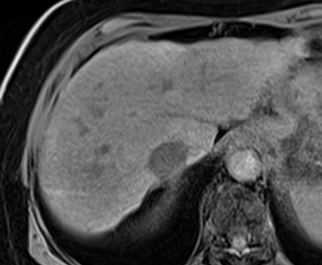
MRI of the liver with gadolinium, six axial images at one level of the liver.
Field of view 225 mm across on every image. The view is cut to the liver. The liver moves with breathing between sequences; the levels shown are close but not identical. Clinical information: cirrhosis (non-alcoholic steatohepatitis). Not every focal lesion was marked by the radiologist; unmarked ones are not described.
Image 1 of 6: Unenhanced T1 fat-sat. A 1.6 cm nodule in segment 4 is slightly brighter than the liver on pre-contrast T1.
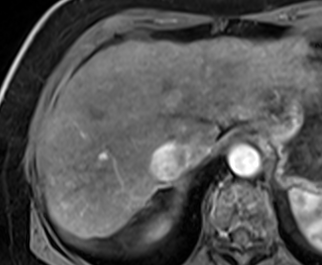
Image 2 of 6: Arterial phase T1 with fat suppression. The nodule is hyperintense in the arterial phase.
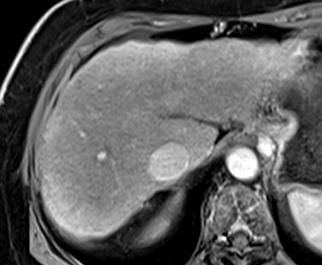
Image 3 of 6: Fat-suppressed T1, portal venous phase. The nodule has no correlate in the portal venous phase.
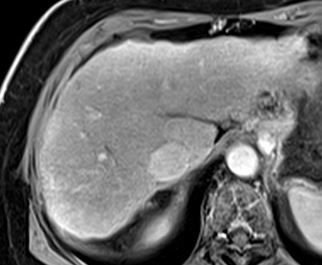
Image 4 of 6: Fat-suppressed T1, delayed phase. The nodule is not visible in the delayed phase.
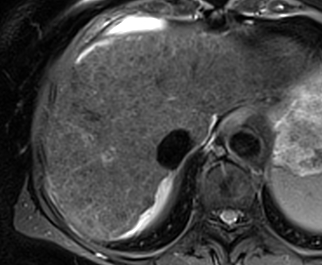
Image 5 of 6: T2 with fat suppression. The nodule cannot be told from the liver on T2.
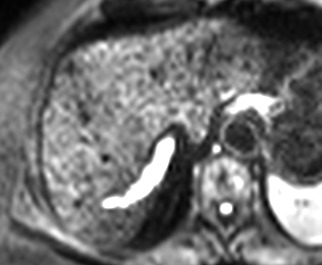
Image 6 of 6: DWI at high b-value (b = 800). The nodule has no correlate on high b-value diffusion.
- Impression: 1.6 cm segment 4 nodule. Major features: arterial phase hyperenhancement. LI-RADS category LR-3 (intermediate probability of malignancy). Recorded as a presumed dysplastic nodule; not diagnosed as HCC.